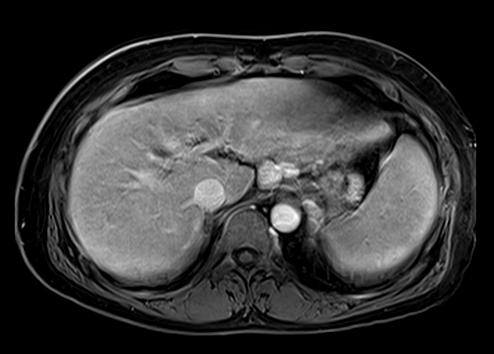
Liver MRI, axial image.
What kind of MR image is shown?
Delayed phase T1 with fat suppression.
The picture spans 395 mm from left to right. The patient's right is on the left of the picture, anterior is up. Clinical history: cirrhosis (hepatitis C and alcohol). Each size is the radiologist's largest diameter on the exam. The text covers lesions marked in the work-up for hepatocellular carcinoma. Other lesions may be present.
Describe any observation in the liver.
This image shows a 3.7 cm lesion in segment II. It is brighter than the liver in the delayed phase. This slice passes off its center. The radiologist also recorded washout in the delayed phase, which is hard to see on this image.
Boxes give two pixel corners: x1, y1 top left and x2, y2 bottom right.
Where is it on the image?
The lesion lies within x1=298 y1=138 x2=330 y2=160.
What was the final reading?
Reading of the full exam: LI-RADS category LR-5 (definitely HCC). Diagnosed as hepatocellular carcinoma on imaging.